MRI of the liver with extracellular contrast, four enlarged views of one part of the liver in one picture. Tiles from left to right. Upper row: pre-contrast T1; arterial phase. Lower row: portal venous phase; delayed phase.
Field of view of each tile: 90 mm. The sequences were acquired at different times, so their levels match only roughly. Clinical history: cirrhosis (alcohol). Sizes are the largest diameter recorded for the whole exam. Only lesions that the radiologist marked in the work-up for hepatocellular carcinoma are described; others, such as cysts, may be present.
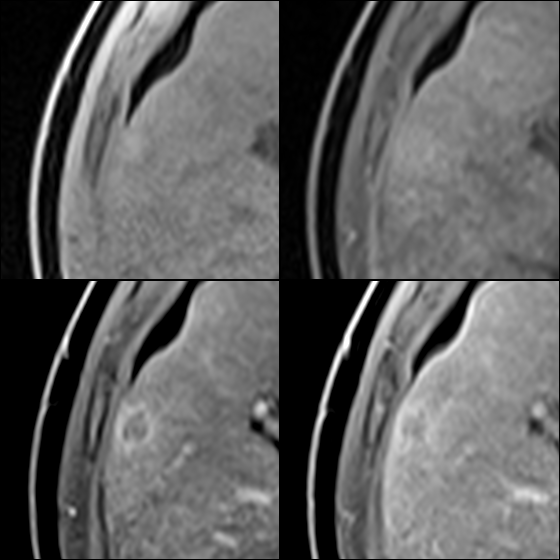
{"findings": "This image shows a 15 mm observation in segment VIII. It has high signal on pre-contrast T1. It is brighter than the liver in the arterial phase. It is partly darker than the liver in the portal venous phase (subtle washout) and has an enhancing capsule. It has nearly the same signal as the liver in the delayed phase.",
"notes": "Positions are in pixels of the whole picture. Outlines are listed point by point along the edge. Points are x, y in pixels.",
"position": "Outline of the 15 mm observation in segment VIII on the delayed phase tile: 415,403 428,411 428,441 423,446 409,442 400,433 400,415.", "impression": "15 mm observation in segment VIII. Also recorded: fat in the lesion. LI-RADS LR-5. Diagnosed as hepatocellular carcinoma on imaging. Also in view: a 28 mm observation in segment VIII (LR-5, HCC by imaging)."}